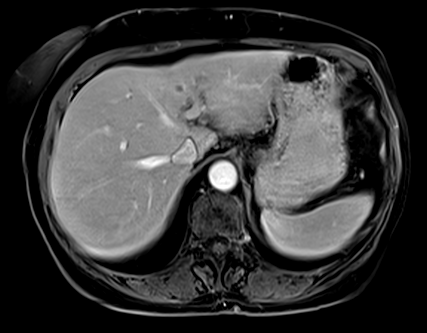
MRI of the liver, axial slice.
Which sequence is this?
Fat-suppressed T1, portal venous phase.
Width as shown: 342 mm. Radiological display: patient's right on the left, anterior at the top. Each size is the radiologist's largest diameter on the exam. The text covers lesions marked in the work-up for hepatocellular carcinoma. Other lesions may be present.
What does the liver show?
This patient had no HCC. The liver is cirrhotic.